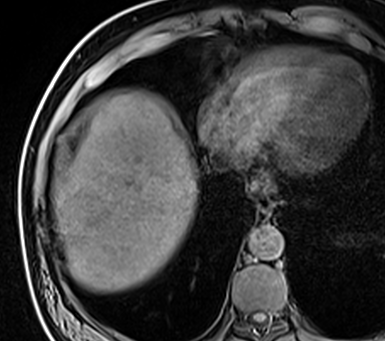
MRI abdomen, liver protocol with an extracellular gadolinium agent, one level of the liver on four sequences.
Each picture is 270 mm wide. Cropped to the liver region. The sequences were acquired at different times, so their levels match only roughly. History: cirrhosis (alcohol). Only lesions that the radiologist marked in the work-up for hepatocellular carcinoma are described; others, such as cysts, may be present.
1. Pre-contrast T1 with fat suppression. A 13 mm nodule in segment 7 is hypointense on pre-contrast T1.
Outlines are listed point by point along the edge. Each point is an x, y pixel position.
The outline of the nodule runs through 105,245 111,245 115,251 113,253 107,253 103,249.
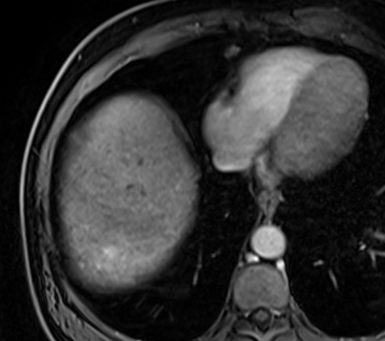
2. T1 fat-sat after contrast, arterial phase. The nodule shows arterial phase hyperenhancement. The outline of the nodule runs through 107,247 115,248 116,252 113,256 107,254 105,251.
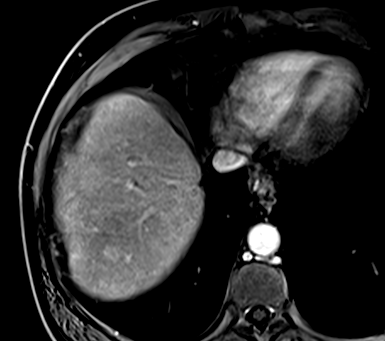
3. Portal venous phase T1 with fat suppression. The nodule shows no washout in the portal venous phase and has no enhancing capsule. Outline of the nodule: 106,247 113,247 115,249 117,253 117,259 115,261 104,252.
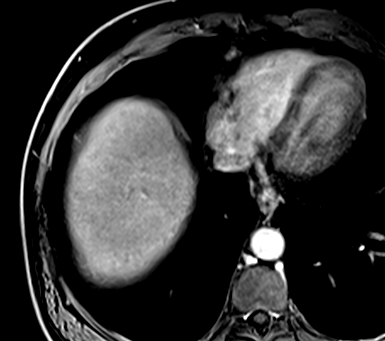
4. Fat-suppressed T1, delayed phase. The nodule cannot be told from the liver in the delayed phase.
IMPRESSION: Nodule of 13 mm in segment 7. LI-RADS LR-2. Final label: hemangioma.